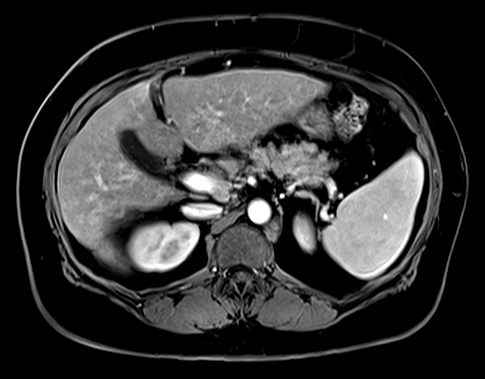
Hepatic MRI, axial image.
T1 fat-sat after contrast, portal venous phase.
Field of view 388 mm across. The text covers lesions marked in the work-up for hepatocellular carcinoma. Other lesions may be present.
No HCC was found on this exam. Background: cirrhosis.